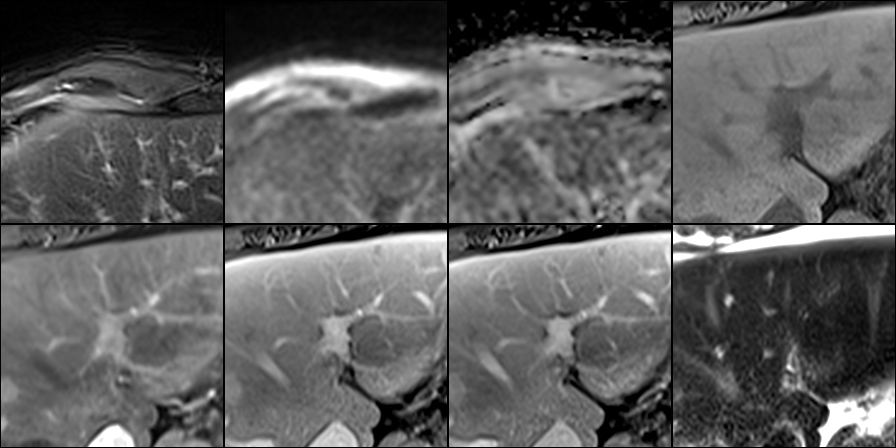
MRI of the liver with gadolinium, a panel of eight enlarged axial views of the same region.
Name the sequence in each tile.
Top row, left to right: fat-suppressed T2; high-b DWI; ADC map; pre-contrast T1. Bottom row: arterial phase; portal venous phase; delayed phase; T2 HASTE.
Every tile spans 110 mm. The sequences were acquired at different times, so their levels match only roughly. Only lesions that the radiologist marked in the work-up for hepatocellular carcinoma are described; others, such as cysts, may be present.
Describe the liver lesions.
This patient had no HCC. Chronic liver disease without cirrhosis.